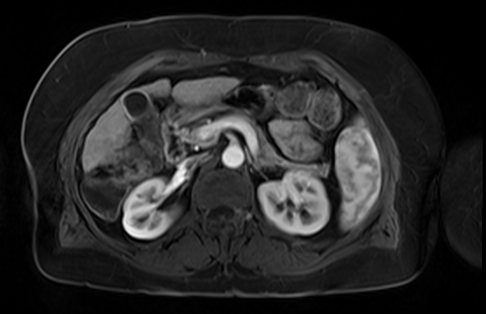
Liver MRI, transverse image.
T1 fat-sat after contrast, arterial phase.
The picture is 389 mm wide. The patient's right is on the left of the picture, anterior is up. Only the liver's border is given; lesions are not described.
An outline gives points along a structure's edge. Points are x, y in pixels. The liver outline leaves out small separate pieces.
The liver's border passes through 119,103 122,108 122,114 127,122 127,133 112,145 102,159 86,167 85,154 89,136 109,111. A separate part of the liver in this plane: 215,79 233,79 237,82 217,95 208,96 196,102 186,102 181,98 174,96 174,91 180,83 193,83. Another part of it: 164,81 167,82 168,85 165,92 153,92 145,88.